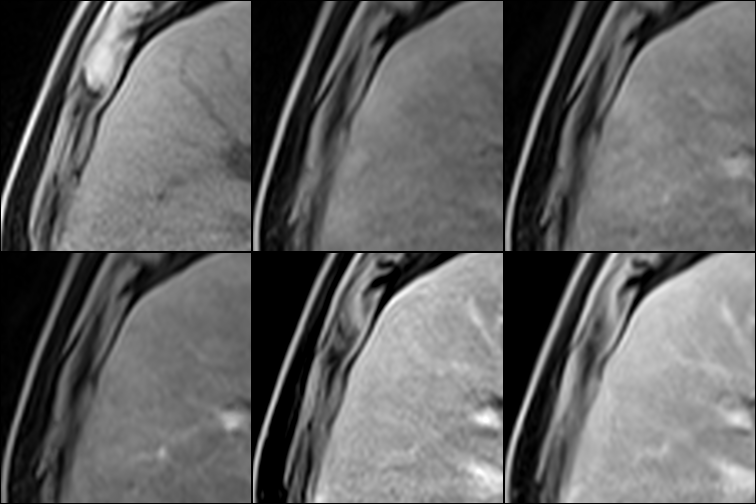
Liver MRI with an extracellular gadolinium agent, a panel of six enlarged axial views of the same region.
Top row, left to right: pre-contrast T1; arterial phase, first of three in one breath-hold; second of three arterial acquisitions. Bottom row: third of three arterial acquisitions; portal venous phase; delayed phase.
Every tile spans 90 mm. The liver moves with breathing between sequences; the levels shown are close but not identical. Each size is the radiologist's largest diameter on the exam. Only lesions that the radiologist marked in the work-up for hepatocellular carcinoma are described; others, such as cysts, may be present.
Impression: No HCC was found on this exam. The liver is cirrhotic.